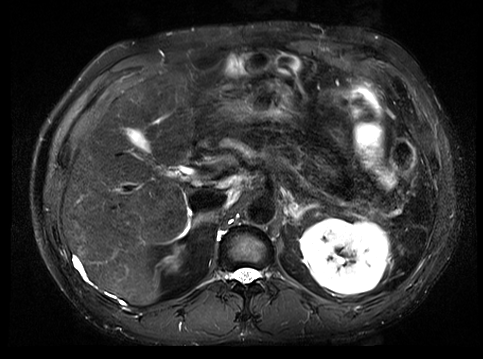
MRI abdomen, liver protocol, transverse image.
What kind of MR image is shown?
T2 with fat suppression.
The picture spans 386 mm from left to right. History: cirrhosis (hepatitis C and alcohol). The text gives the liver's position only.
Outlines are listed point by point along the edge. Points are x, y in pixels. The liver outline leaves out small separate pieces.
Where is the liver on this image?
Liver outline: (176, 72) (183, 74) (188, 81) (192, 99) (191, 134) (188, 150) (183, 157) (172, 162) (167, 162) (159, 158) (155, 145) (142, 128) (135, 123) (128, 124) (121, 131) (120, 135) (120, 145) (118, 148) (119, 154) (123, 158) (140, 165) (148, 176) (155, 174) (171, 177) (176, 180) (186, 202) (184, 225) (180, 231) (168, 239) (154, 239) (149, 244) (148, 261) (156, 277) (156, 289) (149, 302) (144, 304) (134, 304) (128, 302) (111, 290) (97, 284) (89, 273) (83, 258) (73, 246) (65, 231) (65, 209) (67, 196) (74, 172) (83, 154) (93, 136) (115, 104) (138, 87).